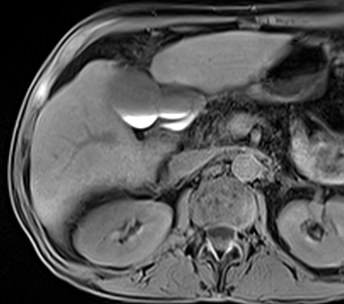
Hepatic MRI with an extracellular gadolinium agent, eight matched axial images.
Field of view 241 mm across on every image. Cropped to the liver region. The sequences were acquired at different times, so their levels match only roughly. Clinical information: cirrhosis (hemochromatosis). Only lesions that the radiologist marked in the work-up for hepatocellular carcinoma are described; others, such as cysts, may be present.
Image 1: Unenhanced T1 fat-sat. A 15 mm segment 5 lesion has low signal on pre-contrast T1.
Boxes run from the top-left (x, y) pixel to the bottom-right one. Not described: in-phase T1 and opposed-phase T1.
Position of the lesion: (103, 132) to (117, 143).
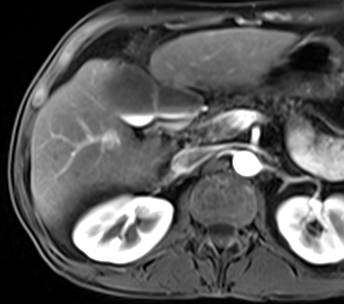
Image 2: Fat-suppressed T1, arterial phase. The lesion shows arterial phase hyperenhancement. The lesion lies within (102, 130) to (116, 148).
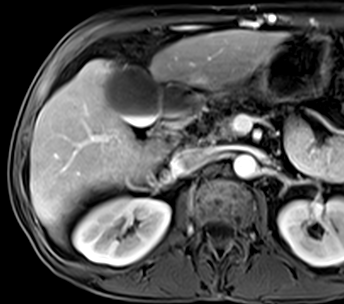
Image 3: Portal venous phase T1 with fat suppression. The lesion does not wash out in the portal venous phase and shows no capsule. The lesion lies within (109, 132) to (117, 148).
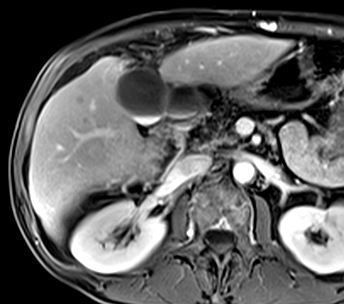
Image 4: Fat-suppressed T1, delayed phase. The lesion shows no washout in the delayed phase. Bounding box of the lesion: (112, 130) to (121, 142).
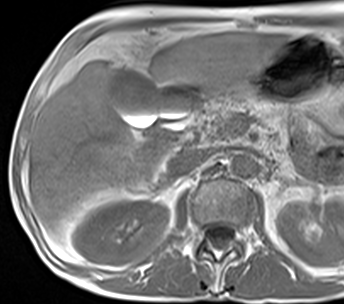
Image 5: In-phase T1.
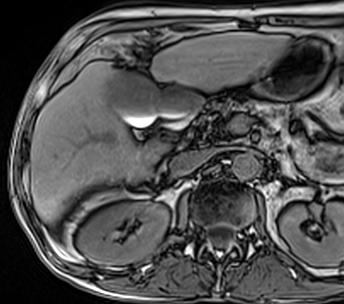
Image 6: T1 out-of-phase.
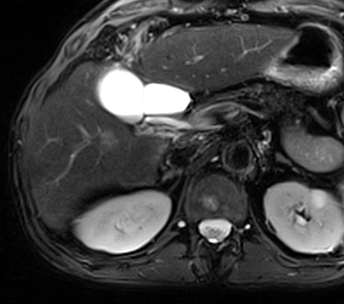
Image 7: Fat-suppressed T2. The lesion is hyperintense on T2. Position of the lesion: (101, 131) to (115, 149).
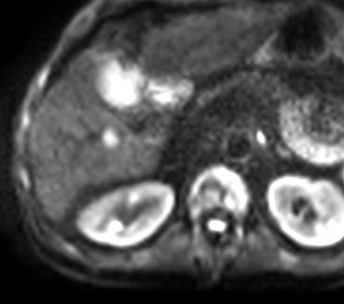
Image 8: DWI at high b-value (b = 800 s/mm²). The lesion has high signal on high b-value diffusion. The lesion lies within (103, 132) to (117, 146).
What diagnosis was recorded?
15 mm lesion in segment 5. Major LI-RADS features recorded: arterial phase hyperenhancement. LR-4, probably HCC. The major features alone give LR-3; ancillary features allow a step up to LR-4. Biopsy showed moderately differentiated hepatocellular carcinoma.